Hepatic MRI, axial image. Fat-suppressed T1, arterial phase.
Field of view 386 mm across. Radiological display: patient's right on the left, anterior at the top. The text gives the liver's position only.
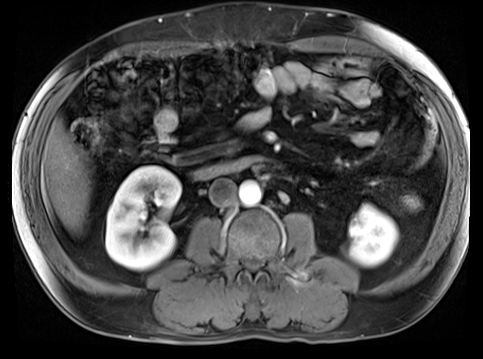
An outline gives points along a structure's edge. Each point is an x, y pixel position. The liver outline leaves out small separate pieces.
The liver's border passes through 60,122 62,122 62,131 64,135 81,157 87,172 88,198 86,201 86,218 84,226 80,232 74,230 68,225 57,210 50,193 48,171 49,151 54,130.